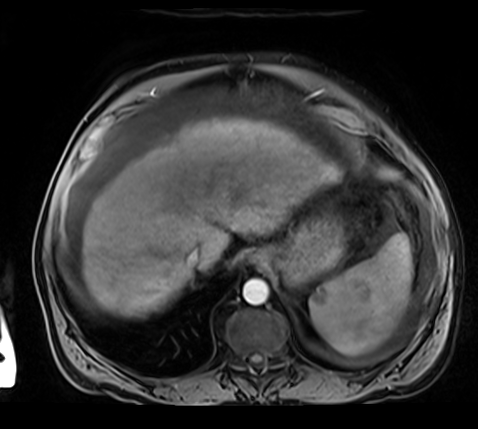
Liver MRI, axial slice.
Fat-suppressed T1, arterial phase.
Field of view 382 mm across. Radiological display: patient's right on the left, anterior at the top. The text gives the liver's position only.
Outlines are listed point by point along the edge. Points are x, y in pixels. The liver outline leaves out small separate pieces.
The liver's border passes through 217,123 248,123 275,131 316,153 334,169 336,175 332,179 310,188 293,202 270,228 260,232 239,230 231,227 215,216 205,214 203,218 204,221 224,234 226,236 226,240 218,251 203,266 203,242 200,240 195,241 182,256 182,262 186,272 185,278 165,300 157,303 149,311 123,312 107,307 99,300 93,291 87,273 86,249 88,229 98,202 117,181 148,157 173,145 190,130.